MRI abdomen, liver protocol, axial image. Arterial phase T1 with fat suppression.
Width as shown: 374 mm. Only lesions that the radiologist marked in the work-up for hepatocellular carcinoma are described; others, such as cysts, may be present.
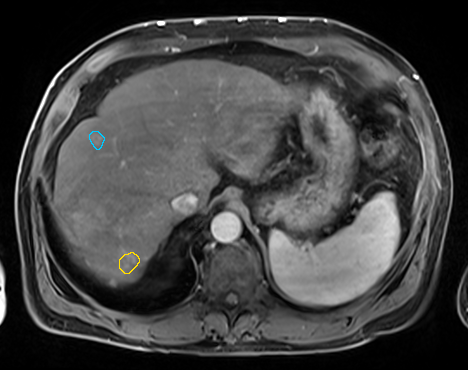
Findings: A 12 mm segment VIII observation is seen. It is brighter than the liver in the arterial phase. This image shows a 15 mm observation in segment VII. It is brighter than the liver in the arterial phase.
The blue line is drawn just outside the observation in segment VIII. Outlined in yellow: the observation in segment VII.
Conclusion: Whole exam. The observation in segment VIII: LR-2, hemangioma. The observation in segment VII: LR-2, hemangioma.